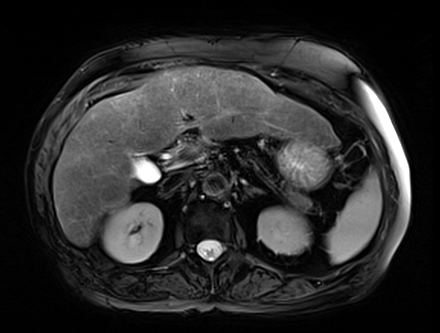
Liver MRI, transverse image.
T2 with fat suppression.
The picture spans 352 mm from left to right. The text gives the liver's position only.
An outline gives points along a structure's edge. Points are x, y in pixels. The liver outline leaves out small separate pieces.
Liver outline: (193, 66) (230, 70) (260, 81) (275, 95) (285, 96) (296, 101) (324, 118) (328, 122) (333, 135) (339, 141) (338, 143) (320, 144) (290, 135) (278, 135) (270, 132) (249, 133) (234, 137) (206, 135) (200, 119) (192, 112) (187, 112) (181, 118) (182, 129) (168, 143) (154, 152) (130, 152) (127, 155) (132, 165) (132, 174) (129, 180) (129, 197) (127, 201) (104, 210) (98, 216) (89, 231) (88, 240) (84, 245) (79, 245) (74, 242) (64, 229) (63, 223) (58, 215) (57, 202) (55, 200) (55, 175) (69, 136) (86, 115) (96, 106) (113, 98) (129, 95) (141, 89) (149, 81) (160, 74) (164, 74) (172, 70) (187, 69).